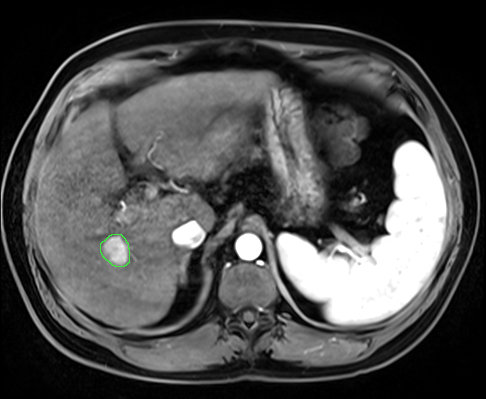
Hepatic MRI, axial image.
T1 fat-sat after contrast, arterial phase.
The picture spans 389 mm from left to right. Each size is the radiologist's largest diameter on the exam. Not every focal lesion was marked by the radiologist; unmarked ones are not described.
There is a lesion of 29 mm in segment VII. It is hyperenhancing in the arterial phase.
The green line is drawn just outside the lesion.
With all sequences, the radiologist's category is LR-5 (definitely HCC). Diagnosed as hepatocellular carcinoma on imaging.